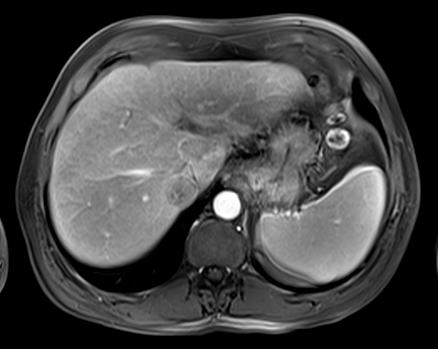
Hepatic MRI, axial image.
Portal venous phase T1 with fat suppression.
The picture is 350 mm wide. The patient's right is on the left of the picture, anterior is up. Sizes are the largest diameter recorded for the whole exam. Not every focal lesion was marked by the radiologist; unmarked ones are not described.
Findings: Mass of 32 mm in segment VII. It is darker than the liver in the portal venous phase (washout). An enhancing capsule in the portal venous phase was recorded for this lesion.
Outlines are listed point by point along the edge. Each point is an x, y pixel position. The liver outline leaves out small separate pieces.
Outline of the mass: (169, 175) (189, 175) (197, 183) (197, 195) (190, 204) (172, 204) (163, 194) (164, 181).
IMPRESSION: On the whole exam it was read as LR-5 (definitely HCC). Tissue diagnosis: moderately differentiated HCC.
The outline of the liver runs through (161, 62) (188, 62) (190, 64) (271, 62) (277, 65) (287, 65) (303, 76) (306, 81) (306, 87) (311, 94) (311, 98) (298, 101) (284, 108) (266, 123) (262, 123) (259, 126) (252, 128) (244, 135) (238, 137) (229, 146) (229, 153) (225, 159) (221, 161) (212, 177) (200, 190) (197, 197) (188, 202) (177, 213) (172, 222) (158, 236) (151, 246) (130, 259) (118, 264) (97, 264) (81, 256) (74, 249) (69, 247) (55, 225) (52, 183) (54, 180) (54, 168) (57, 160) (57, 153) (59, 151) (59, 144) (62, 140) (62, 133) (74, 114) (89, 99) (94, 91) (114, 72) (124, 67) (140, 67) (144, 70) (152, 70).